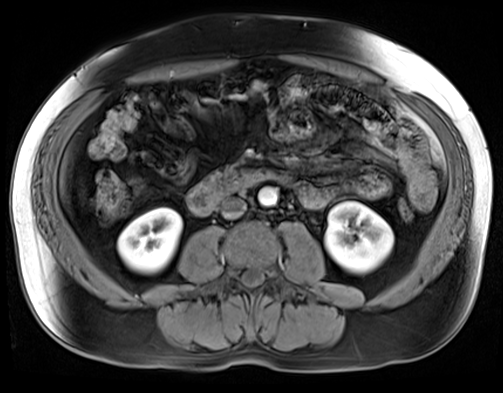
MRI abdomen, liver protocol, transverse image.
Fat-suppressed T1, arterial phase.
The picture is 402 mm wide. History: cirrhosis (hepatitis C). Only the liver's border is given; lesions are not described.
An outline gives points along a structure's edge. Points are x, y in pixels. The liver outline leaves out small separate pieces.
The outline of the liver runs through 79,179 84,180 84,202 82,202 80,197.